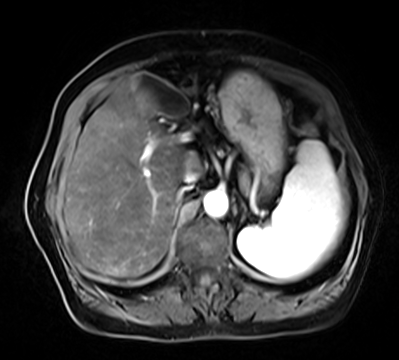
Liver MRI, axial image.
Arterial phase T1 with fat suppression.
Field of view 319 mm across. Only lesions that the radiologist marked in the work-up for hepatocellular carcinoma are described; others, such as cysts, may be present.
No HCC was found on this exam. Known cirrhosis.